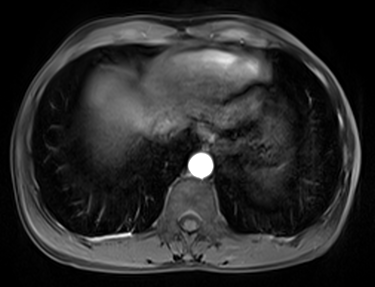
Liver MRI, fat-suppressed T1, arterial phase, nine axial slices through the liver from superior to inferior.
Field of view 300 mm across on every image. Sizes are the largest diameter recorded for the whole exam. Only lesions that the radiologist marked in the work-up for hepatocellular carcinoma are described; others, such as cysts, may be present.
(1/9)
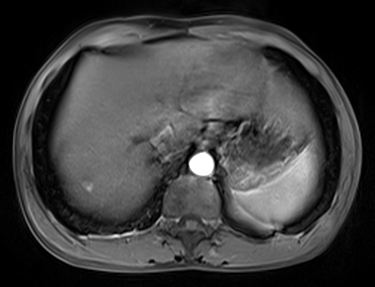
(2/9) A 10 mm nodule in segment 7 is brighter than the liver in the arterial phase.
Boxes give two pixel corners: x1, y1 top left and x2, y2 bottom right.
The nodule in segment 7 lies within x1=83 y1=181 x2=92 y2=190.
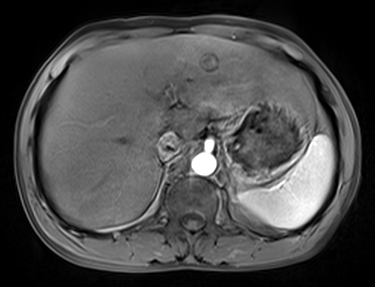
(3/9) An 18 mm segment 2 nodule has nearly the same signal as the liver in the arterial phase. Position of the 18 mm nodule in segment 2: x1=200 y1=53 x2=218 y2=71.
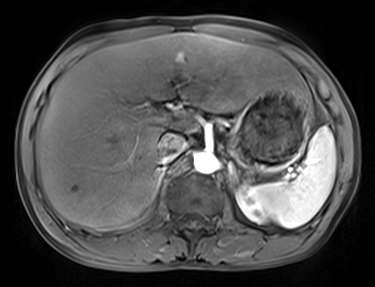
(4/9) A 12 mm nodule in segment 2 is hyperenhancing in the arterial phase. Position of the 12 mm nodule in segment 2: x1=175 y1=50 x2=186 y2=62.
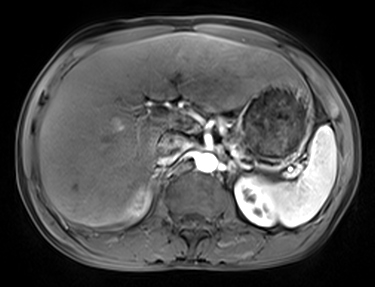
(5/9) A nodule of 14 mm in segment 5 enhances more than the liver in the arterial phase. The nodule in segment 5 lies within x1=111 y1=115 x2=123 y2=132.
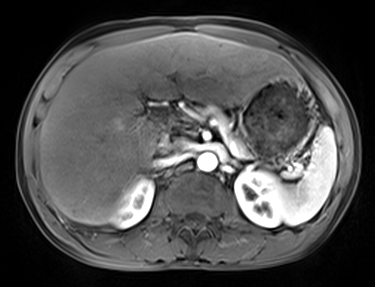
(6/9) The nodule in segment 5 is seen again. The nodule in segment 5 lies within x1=113 y1=117 x2=122 y2=129.
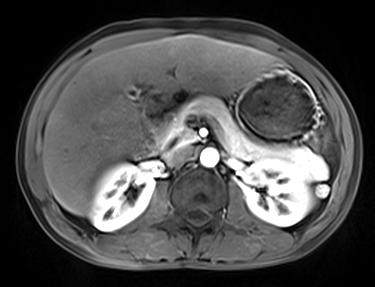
(7/9)
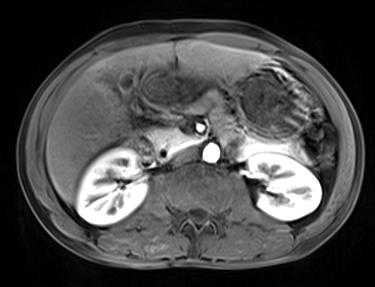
(8/9)
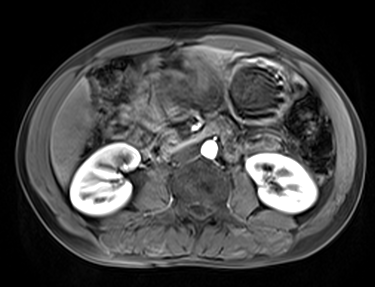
(9/9)
Impression: Marked on the whole exam (four): 10 mm nodule in segment 7, LR-5, HCC by imaging; 14 mm segment 5 nodule, LR-5, HCC by imaging; 12 mm segment 2 nodule, LR-5, HCC by imaging; 18 mm segment 2 nodule, LR-5, HCC by imaging. Recorded pattern: multiple tumors; Barcelona criteria: beyond early stage. Known cirrhosis. Background liver as recorded for the exam: mild cirrhotic distortion.